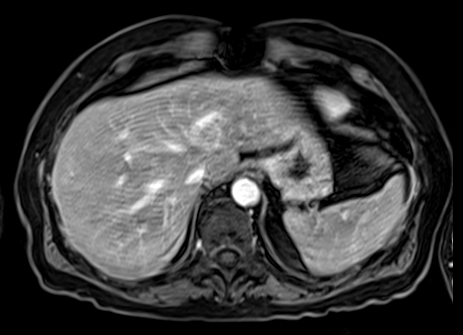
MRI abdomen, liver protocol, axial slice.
Fat-suppressed T1, delayed phase.
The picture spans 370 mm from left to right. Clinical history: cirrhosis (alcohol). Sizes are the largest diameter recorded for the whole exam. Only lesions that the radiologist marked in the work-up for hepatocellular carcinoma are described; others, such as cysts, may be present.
FINDINGS: This image shows a lesion in segments 2 and 4. It is brighter than the liver in the delayed phase. An enhancing capsule in the delayed phase was recorded for this lesion. Washout in the delayed phase was recorded for this lesion but is not obvious on this image.
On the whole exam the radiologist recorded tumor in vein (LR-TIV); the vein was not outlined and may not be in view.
Conclusion: Tissue diagnosis: well differentiated HCC.